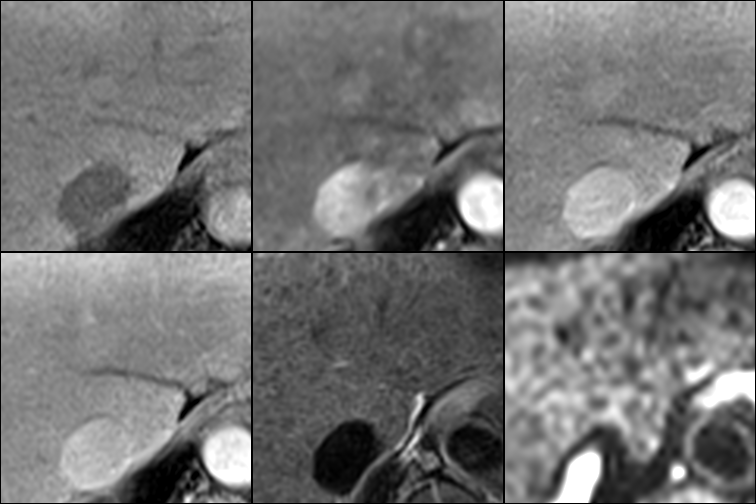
MRI of the liver with gadolinium, a panel of six enlarged axial views of the same region.
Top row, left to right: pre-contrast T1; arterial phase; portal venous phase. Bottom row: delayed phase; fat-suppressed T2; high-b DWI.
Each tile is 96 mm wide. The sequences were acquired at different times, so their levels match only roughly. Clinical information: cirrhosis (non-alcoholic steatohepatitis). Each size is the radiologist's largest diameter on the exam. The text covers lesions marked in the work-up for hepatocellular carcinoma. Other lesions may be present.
There is a lesion of 16 mm in segment IV. It is mildly hyperintense on pre-contrast T1. It is hyperintense in the arterial phase. It has no correlate in the portal venous phase, in the delayed phase, on T2 or on high b-value diffusion.
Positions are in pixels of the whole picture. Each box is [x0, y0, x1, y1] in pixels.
On the arterial phase tile, the lesion lies within [340, 71, 368, 103]. Major LI-RADS features recorded: arterial phase hyperenhancement. LR-3 (intermediate probability of malignancy). The radiologist's working diagnosis was a dysplastic nodule.